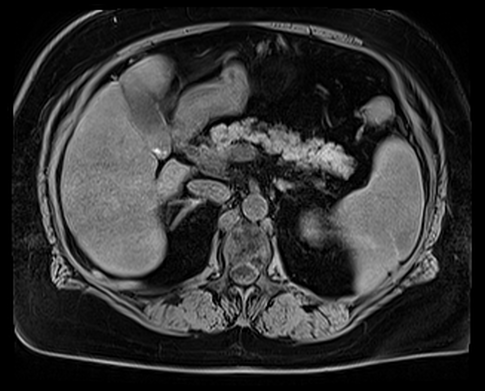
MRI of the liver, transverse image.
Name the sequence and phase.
Fat-suppressed T1 before contrast.
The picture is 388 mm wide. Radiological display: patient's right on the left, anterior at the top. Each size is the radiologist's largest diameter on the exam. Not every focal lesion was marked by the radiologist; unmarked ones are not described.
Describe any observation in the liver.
No HCC was found on this exam. The liver is cirrhotic.